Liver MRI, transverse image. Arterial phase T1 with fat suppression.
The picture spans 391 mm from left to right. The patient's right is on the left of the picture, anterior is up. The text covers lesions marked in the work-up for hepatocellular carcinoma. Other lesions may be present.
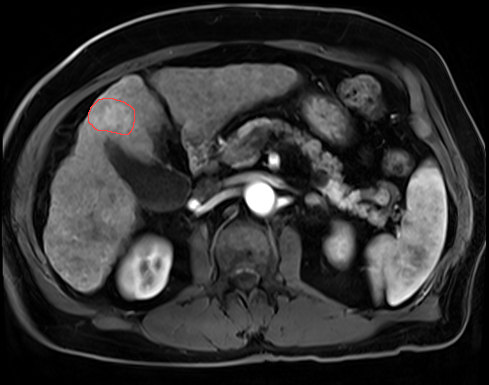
45 mm segment IV observation. It enhances more than the liver in the arterial phase.
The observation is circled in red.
With all sequences, the radiologist's category is LI-RADS LR-5. HCC by imaging criteria.